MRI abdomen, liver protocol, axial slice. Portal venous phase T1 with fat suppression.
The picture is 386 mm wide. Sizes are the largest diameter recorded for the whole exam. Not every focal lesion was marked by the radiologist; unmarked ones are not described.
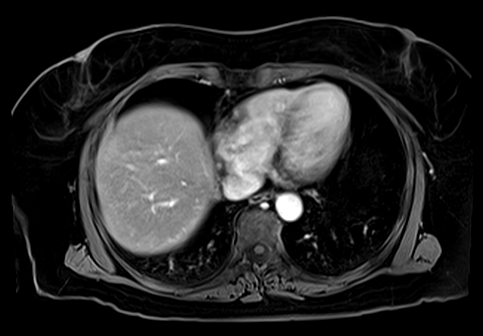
This patient had no HCC. No cirrhosis was recorded.